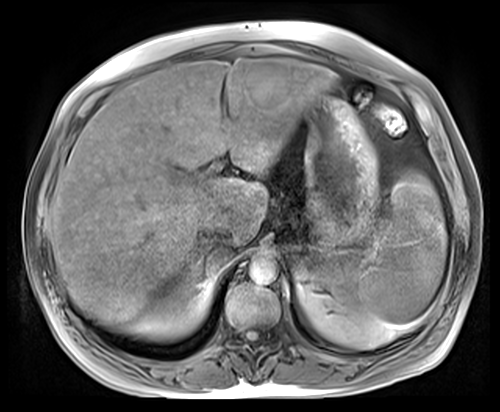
MRI abdomen, liver protocol, axial slice.
Fat-suppressed T1 before contrast.
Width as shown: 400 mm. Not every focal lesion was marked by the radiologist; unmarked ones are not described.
Findings: Mass of 42 mm in segment III. It has nearly the same signal as the liver on pre-contrast T1.
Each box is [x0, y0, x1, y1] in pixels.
The mass lies within [246, 63, 289, 107].
Conclusion: With all sequences, the radiologist's category is LR-5, definitely HCC. HCC by imaging criteria.